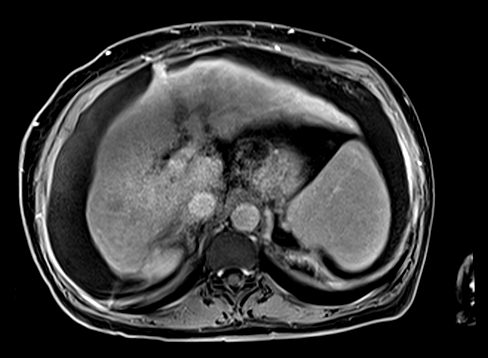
Liver MRI, axial slice.
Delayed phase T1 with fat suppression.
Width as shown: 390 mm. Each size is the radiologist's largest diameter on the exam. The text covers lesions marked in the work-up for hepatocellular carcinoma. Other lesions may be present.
Description: Lesion of 1.5 cm in segment 6. It washes out in the delayed phase and has no enhancing capsule. 1.8 cm segment 3 lesion. It is partly darker than the liver in the delayed phase (subtle washout) and has no enhancing capsule.
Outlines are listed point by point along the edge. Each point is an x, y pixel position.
The outline of the lesion in segment 6 runs through 113,197 122,198 122,205 118,209 111,209 108,207 108,200. The outline of the lesion in segment 3 runs through 211,69 216,75 215,83 203,83 203,78.
Impression: Whole exam. The lesion in segment 6: LR-5, HCC by imaging. The lesion in segment 3: LR-5, HCC by imaging.